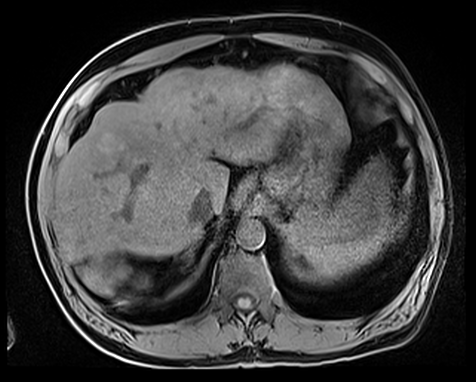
Hepatic MRI, axial image.
Fat-suppressed T1 before contrast.
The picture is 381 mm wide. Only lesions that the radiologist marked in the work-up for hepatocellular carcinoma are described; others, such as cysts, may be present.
{"findings": "This image shows a 28 mm nodule in segment 8. It is slightly brighter than the liver on pre-contrast T1.", "impression": "Reading of the full exam: LI-RADS LR-5. Diagnosed as hepatocellular carcinoma on imaging."}